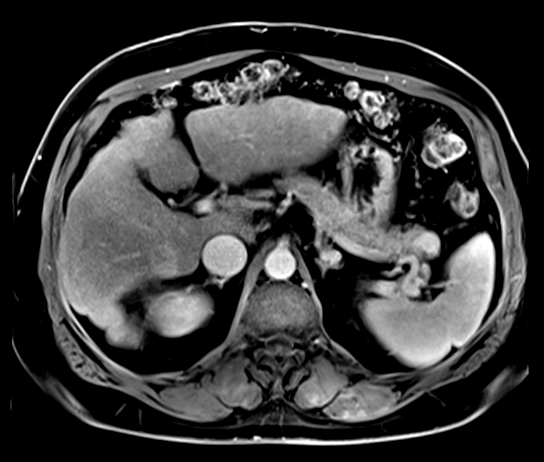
Liver MRI, transverse image.
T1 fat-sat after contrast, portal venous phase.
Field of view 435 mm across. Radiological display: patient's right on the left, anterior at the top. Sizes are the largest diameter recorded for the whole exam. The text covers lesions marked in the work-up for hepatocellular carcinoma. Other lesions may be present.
Description: There is a mass of 32 mm in segment 6. It stays brighter than the liver in the portal venous phase (no washout) and has a non-enhancing capsule.
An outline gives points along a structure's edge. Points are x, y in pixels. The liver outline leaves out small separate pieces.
Outline of the mass: (157, 245) (168, 247) (174, 257) (177, 264) (177, 269) (172, 277) (161, 276) (151, 267) (151, 251) (153, 247).
The outline of the liver runs through (161, 113) (167, 113) (170, 123) (167, 138) (175, 140) (194, 165) (195, 179) (189, 185) (161, 187) (154, 181) (146, 165) (138, 165) (135, 173) (140, 187) (150, 193) (165, 212) (188, 218) (209, 218) (230, 210) (247, 210) (254, 241) (246, 241) (237, 231) (218, 231) (204, 240) (197, 264) (189, 274) (173, 278) (158, 276) (123, 291) (118, 296) (118, 303) (123, 308) (125, 318) (138, 334) (138, 342) (133, 347) (120, 347) (111, 342) (109, 328) (97, 321) (91, 310) (84, 311) (79, 308) (70, 295) (64, 264) (69, 205) (97, 155) (108, 148) (135, 119) (155, 119). A separate part of the liver in this plane: (279, 97) (289, 97) (298, 101) (321, 104) (329, 109) (334, 109) (343, 113) (342, 125) (326, 150) (315, 160) (311, 160) (306, 164) (301, 164) (296, 167) (282, 167) (280, 169) (264, 170) (262, 172) (256, 172) (249, 175) (244, 179) (221, 179) (211, 175) (205, 169) (200, 155) (195, 148) (193, 136) (188, 128) (188, 116) (193, 113) (206, 113) (214, 109) (251, 108) (257, 104).